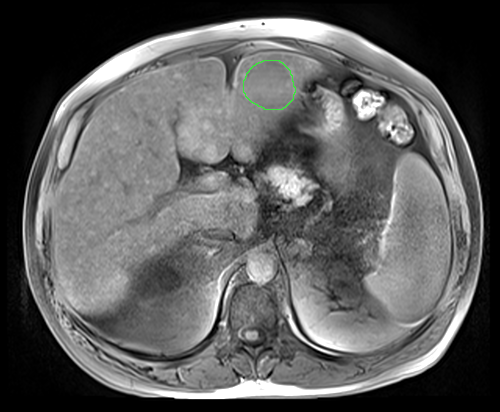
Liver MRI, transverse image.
Pre-contrast T1 with fat suppression.
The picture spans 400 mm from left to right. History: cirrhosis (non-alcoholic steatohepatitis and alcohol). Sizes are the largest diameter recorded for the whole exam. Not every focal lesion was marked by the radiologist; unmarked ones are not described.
Findings: A 42 mm mass in segment III is seen. It has nearly the same signal as the liver on pre-contrast T1.
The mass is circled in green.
Conclusion: On the whole exam it was read as LR-5, definitely HCC. Diagnosed as hepatocellular carcinoma on imaging.